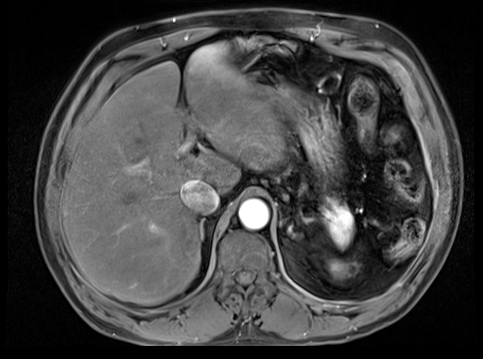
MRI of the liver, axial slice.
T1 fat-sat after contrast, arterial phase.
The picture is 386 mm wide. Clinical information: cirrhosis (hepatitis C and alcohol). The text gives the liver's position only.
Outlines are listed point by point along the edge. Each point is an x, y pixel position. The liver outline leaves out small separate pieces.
Liver outline: (213, 47) (222, 49) (225, 64) (240, 82) (266, 95) (275, 103) (280, 125) (280, 153) (276, 160) (270, 164) (255, 166) (247, 159) (236, 162) (234, 164) (235, 178) (224, 189) (203, 174) (190, 174) (182, 179) (176, 188) (176, 198) (179, 204) (193, 217) (195, 232) (194, 266) (190, 275) (177, 291) (165, 298) (145, 300) (120, 295) (103, 287) (91, 274) (71, 240) (67, 229) (67, 200) (80, 151) (85, 140) (97, 125) (102, 113) (129, 83) (153, 69) (171, 63) (174, 65) (176, 72) (172, 108) (181, 115) (185, 125) (182, 149) (195, 159) (202, 159) (207, 156) (221, 157) (218, 141) (201, 127) (194, 117) (189, 95) (189, 71) (192, 60) (200, 52).